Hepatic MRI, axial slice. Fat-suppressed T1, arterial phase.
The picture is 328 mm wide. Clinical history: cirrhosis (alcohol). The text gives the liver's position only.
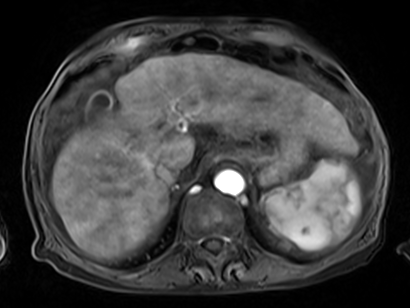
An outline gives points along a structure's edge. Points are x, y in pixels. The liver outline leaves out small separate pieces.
The liver's border passes through (181, 56) (213, 57) (228, 60) (282, 79) (317, 95) (340, 113) (344, 120) (346, 129) (356, 144) (356, 151) (346, 152) (334, 148) (298, 131) (269, 127) (237, 132) (230, 129) (217, 119) (195, 121) (184, 116) (180, 116) (176, 120) (174, 128) (190, 139) (191, 148) (188, 159) (179, 167) (176, 174) (174, 174) (169, 165) (163, 161) (156, 162) (152, 167) (153, 172) (166, 188) (166, 205) (161, 217) (146, 237) (139, 244) (126, 252) (121, 254) (98, 254) (92, 252) (78, 242) (57, 209) (55, 203) (54, 184) (56, 164) (63, 151) (78, 136) (99, 123) (118, 117) (122, 114) (121, 100) (115, 89) (116, 84) (121, 79) (138, 69) (150, 59) (175, 58).